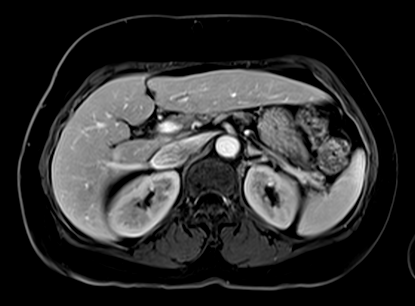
Liver MRI, transverse image.
Fat-suppressed T1, portal venous phase.
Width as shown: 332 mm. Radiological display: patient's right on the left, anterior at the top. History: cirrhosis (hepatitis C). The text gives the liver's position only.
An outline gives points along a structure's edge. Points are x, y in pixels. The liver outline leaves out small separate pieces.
The liver's border passes through 186,72 269,72 271,74 288,75 318,90 324,100 266,105 240,113 181,114 163,111 156,101 149,118 143,122 135,123 129,128 134,136 167,140 188,139 203,134 212,134 214,138 208,147 188,156 172,160 166,165 145,166 120,174 111,186 113,238 89,230 75,222 62,206 53,190 52,183 53,145 70,110 94,89 119,81 128,75 169,75.